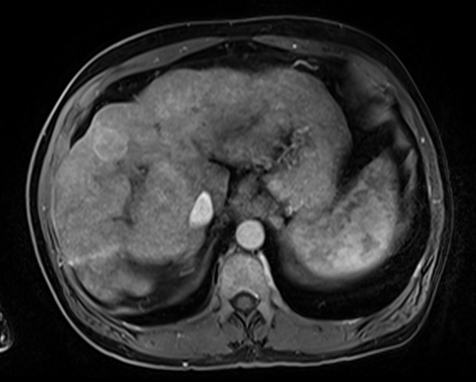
Liver MRI, transverse image.
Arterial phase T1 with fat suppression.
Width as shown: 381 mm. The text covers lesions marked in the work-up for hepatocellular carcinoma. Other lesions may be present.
Findings: There is a 28 mm nodule in segment VIII. It is hyperintense in the arterial phase.
Impression: Reading of the full exam: LI-RADS category LR-5 (definitely HCC). Diagnosed as hepatocellular carcinoma on imaging.